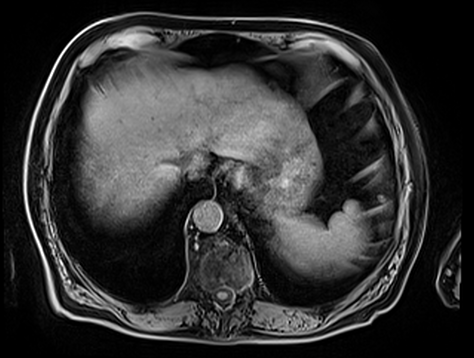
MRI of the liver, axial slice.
Pre-contrast T1 with fat suppression.
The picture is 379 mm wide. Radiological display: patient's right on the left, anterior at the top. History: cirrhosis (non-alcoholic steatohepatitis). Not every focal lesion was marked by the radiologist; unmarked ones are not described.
No HCC was found on this exam.